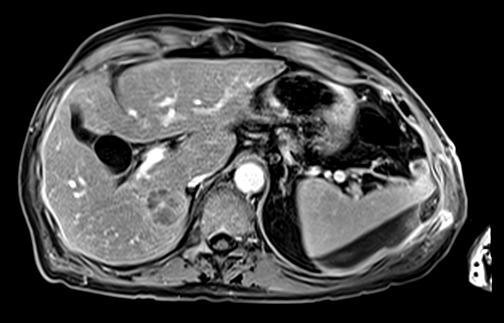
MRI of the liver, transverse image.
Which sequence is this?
T1 fat-sat after contrast, delayed phase.
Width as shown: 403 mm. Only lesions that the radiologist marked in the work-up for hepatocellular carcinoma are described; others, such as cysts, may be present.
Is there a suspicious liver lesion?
Mass of 35 mm in segment 7. It washes out in the delayed phase and is bordered by an enhancing capsule.
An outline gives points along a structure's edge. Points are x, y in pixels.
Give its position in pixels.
The outline of the mass runs through 159,188 176,190 184,198 184,214 182,219 177,224 156,225 145,219 145,213 143,211 143,204 145,199 152,191.
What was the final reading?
With all sequences, the radiologist's category is LR-5 (definitely HCC). Tissue diagnosis: well differentiated HCC.